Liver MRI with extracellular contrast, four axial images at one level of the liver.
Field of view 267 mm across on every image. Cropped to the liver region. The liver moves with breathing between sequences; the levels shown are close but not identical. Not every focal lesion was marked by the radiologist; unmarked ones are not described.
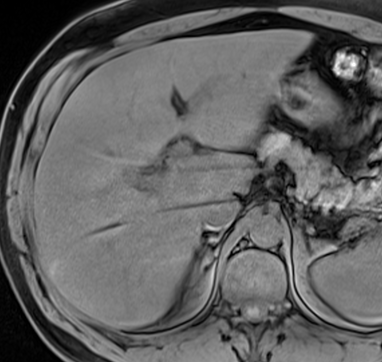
Image 1 of 4: Pre-contrast T1 with fat suppression. A 19 mm segment 7 nodule is about isointense to the liver on pre-contrast T1.
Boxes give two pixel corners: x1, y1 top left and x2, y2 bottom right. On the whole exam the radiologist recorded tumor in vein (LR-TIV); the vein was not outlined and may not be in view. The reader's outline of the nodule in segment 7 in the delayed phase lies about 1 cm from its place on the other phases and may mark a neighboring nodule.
Bounding box of the nodule in segment 7: x1=53 y1=262 x2=63 y2=288.
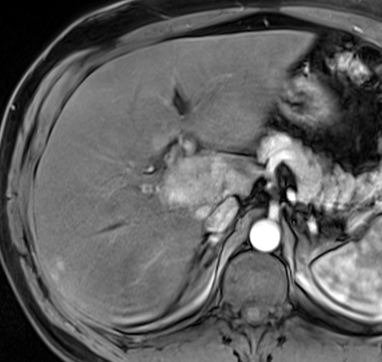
Image 2 of 4: Fat-suppressed T1, arterial phase. The nodule in segment 7 shows arterial phase hyperenhancement. Position of the nodule in segment 7: x1=48 y1=257 x2=63 y2=283.
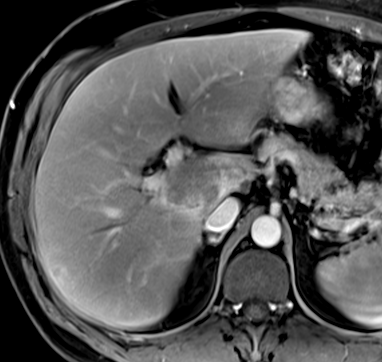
Image 3 of 4: T1 fat-sat after contrast, portal venous phase. The nodule in segment 7 has nearly the same signal as the liver in the portal venous phase and is bordered by an enhancing capsule. The nodule in segment 7 lies within x1=53 y1=265 x2=63 y2=286.
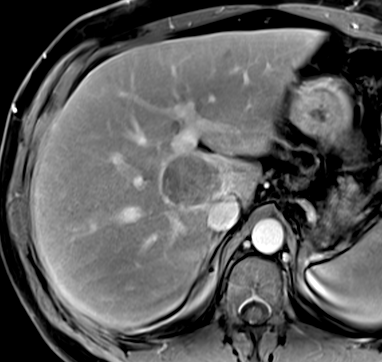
Image 4 of 4: T1 fat-sat after contrast, delayed phase. The nodule in segment 7 is about isointense to the liver in the delayed phase. Position of the nodule in segment 7: x1=57 y1=270 x2=64 y2=285.
Description: The radiologist also recorded washout in the portal venous phase, which is at most subtle on these images.
Summary: 19 mm segment 7 nodule. Major LI-RADS features recorded: arterial phase hyperenhancement, washout and an enhancing capsule. LR-5 (definitely HCC). Tissue diagnosis: well differentiated HCC. Another marked finding is a 70 mm mass in segment 1 (recorded as HCC).